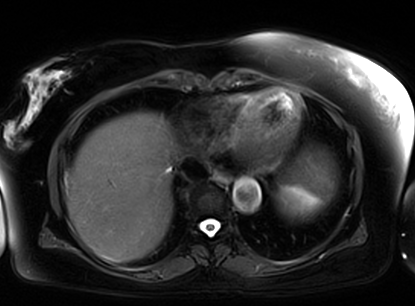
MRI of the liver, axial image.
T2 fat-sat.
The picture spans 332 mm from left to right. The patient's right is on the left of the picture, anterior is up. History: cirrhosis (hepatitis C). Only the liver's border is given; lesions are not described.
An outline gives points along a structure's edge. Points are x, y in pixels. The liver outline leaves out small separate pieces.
The liver's border passes through 130,114 161,115 171,126 172,133 171,191 169,193 169,207 168,214 166,216 165,228 159,238 147,250 132,259 128,257 109,257 93,247 80,231 74,220 73,213 70,210 71,169 79,152 80,146 97,129. A separate part of the liver in this plane: 309,141 314,141 323,146 334,158 335,165 337,167 337,185 334,193 328,200 324,199 315,190 307,187 303,183 280,184 277,182 295,164 303,152 304,146.